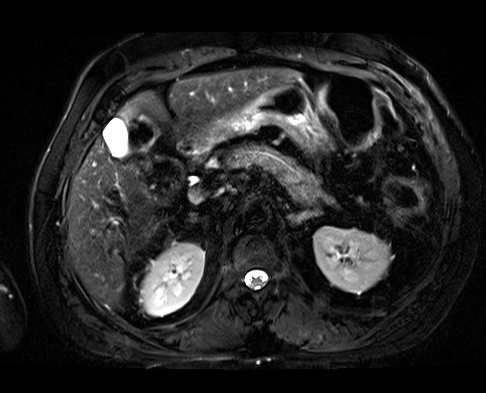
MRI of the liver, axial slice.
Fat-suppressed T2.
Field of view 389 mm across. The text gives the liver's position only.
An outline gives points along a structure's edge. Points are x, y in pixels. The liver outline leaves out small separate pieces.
The liver's border passes through 99,141 101,142 106,155 114,163 127,164 133,162 133,164 140,170 141,182 152,205 152,226 150,231 144,238 132,246 123,258 122,284 118,300 116,302 109,300 96,291 83,274 73,249 73,239 71,234 71,213 74,185 83,166. A separate part of the liver in this plane: 279,69 285,69 292,73 281,75 266,85 254,89 240,102 223,110 213,119 187,135 164,137 162,130 157,128 151,117 144,112 139,112 130,119 123,111 143,94 150,94 161,104 164,112 170,118 174,118 177,114 172,104 172,93 175,87 181,82 210,79 212,77 236,73 268,72 270,70.